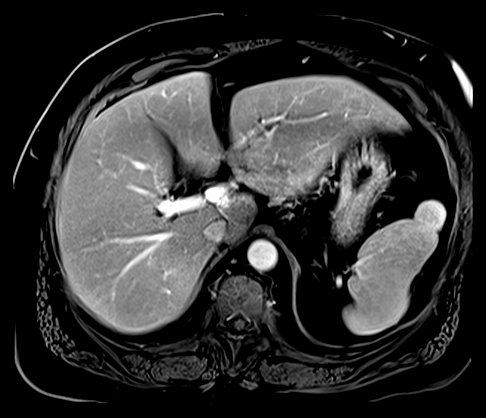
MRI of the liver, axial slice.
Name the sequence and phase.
T1 fat-sat after contrast, portal venous phase.
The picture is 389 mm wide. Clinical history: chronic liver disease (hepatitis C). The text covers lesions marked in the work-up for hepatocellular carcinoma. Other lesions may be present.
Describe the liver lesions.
No HCC was found on this exam.
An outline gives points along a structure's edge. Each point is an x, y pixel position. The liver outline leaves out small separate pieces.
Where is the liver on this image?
The outline of the liver runs through (190, 74) (206, 75) (209, 127) (222, 152) (235, 143) (231, 111) (237, 93) (260, 84) (300, 78) (340, 77) (362, 84) (404, 122) (405, 131) (370, 129) (361, 132) (310, 186) (291, 196) (276, 198) (241, 183) (233, 172) (233, 165) (222, 156) (210, 174) (185, 168) (172, 137) (148, 113) (152, 124) (171, 147) (175, 175) (154, 198) (152, 217) (159, 224) (171, 225) (182, 216) (224, 205) (237, 196) (252, 197) (255, 213) (245, 230) (231, 241) (227, 239) (230, 222) (226, 218) (207, 223) (199, 231) (199, 238) (214, 245) (180, 304) (154, 324) (123, 327) (93, 310) (75, 289) (60, 240) (63, 192) (96, 121) (126, 99).